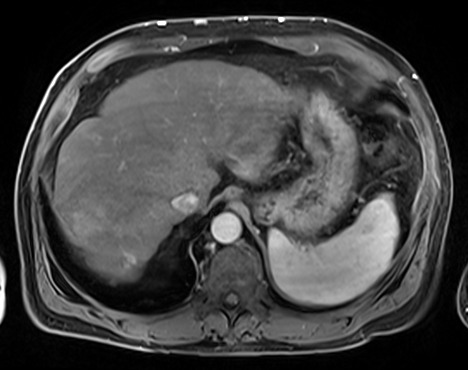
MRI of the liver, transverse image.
T1 fat-sat after contrast, arterial phase.
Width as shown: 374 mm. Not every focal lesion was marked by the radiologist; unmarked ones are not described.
12 mm segment 8 lesion. It shows peripheral arterial enhancement. A 15 mm segment 7 lesion is seen. It is brighter than the liver in the arterial phase.
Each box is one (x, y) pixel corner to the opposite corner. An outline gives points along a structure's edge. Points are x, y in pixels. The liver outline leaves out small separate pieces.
Position of the lesion in segment 8: (93, 134) to (100, 145). The lesion in segment 7 lies within (121, 256) to (135, 272). Whole exam. The lesion in segment 8: LR-2, hemangioma. The lesion in segment 7: LR-2, hemangioma.
The outline of the liver runs through 184,63 223,63 240,69 250,70 263,76 271,83 292,95 295,109 280,124 272,154 266,167 258,176 249,177 240,174 230,168 219,158 215,159 212,165 219,178 210,186 203,202 199,203 199,195 194,187 186,187 172,193 167,198 167,206 173,211 181,214 181,218 177,220 154,245 140,271 135,276 128,279 108,278 98,273 80,256 64,222 56,195 57,171 63,148 74,131 85,123 102,117 104,104 118,90 141,76.